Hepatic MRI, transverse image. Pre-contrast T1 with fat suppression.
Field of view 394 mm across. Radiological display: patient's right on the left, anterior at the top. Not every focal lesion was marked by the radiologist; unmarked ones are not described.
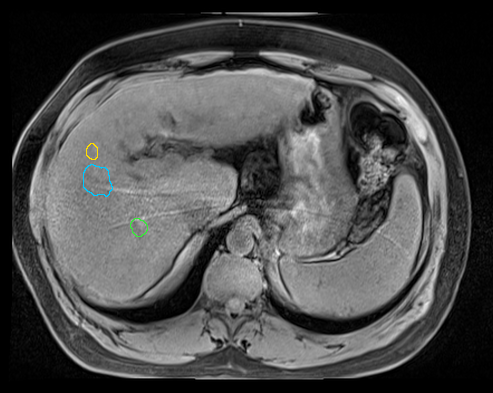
Description: There is a segment 8 lesion. It has nearly the same signal as the liver on pre-contrast T1. This slice passes off its center. Lesion in segment 5. It is about isointense to the liver on pre-contrast T1. It is cut away from its widest part here. There is an 11 mm lesion in segment 6. It is about isointense to the liver on pre-contrast T1.
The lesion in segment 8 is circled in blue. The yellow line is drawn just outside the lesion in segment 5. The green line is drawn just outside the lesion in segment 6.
Conclusion: Whole exam. The lesion in segment 8: LR-5, HCC by imaging. The lesion in segment 5: LR-3, presumed dysplastic nodule. The lesion in segment 6: LR-3, presumed dysplastic nodule.